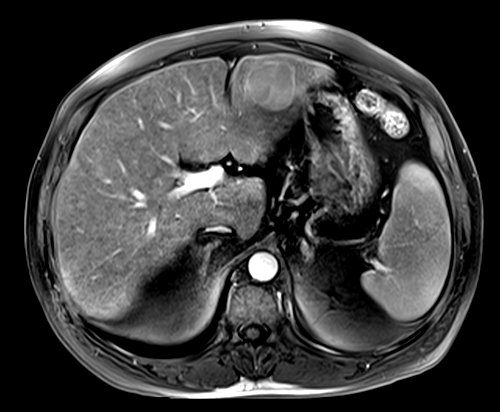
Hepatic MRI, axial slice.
Fat-suppressed T1, portal venous phase.
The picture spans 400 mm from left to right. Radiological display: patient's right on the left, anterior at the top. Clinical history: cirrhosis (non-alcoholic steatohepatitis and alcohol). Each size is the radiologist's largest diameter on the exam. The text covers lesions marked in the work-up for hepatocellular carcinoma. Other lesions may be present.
There is a mass of 42 mm in segment 3. It is brighter than the liver in the portal venous phase. The radiologist also recorded an enhancing capsule in the portal venous phase. Washout in the portal venous phase was recorded for this lesion but is not obvious on this image.
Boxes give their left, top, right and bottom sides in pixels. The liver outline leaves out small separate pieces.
Reading of the full exam: LI-RADS LR-5. HCC by imaging criteria.
The liver lies within left=57, top=52, right=331, bottom=320.